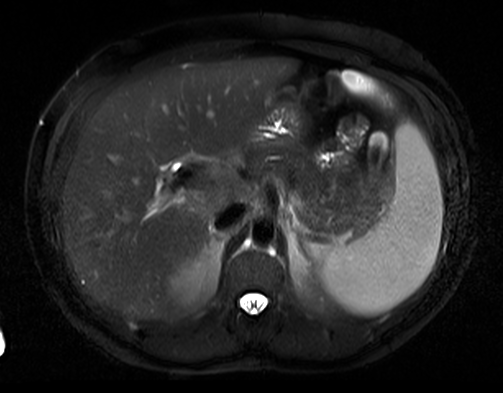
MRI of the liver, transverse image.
T2 with fat suppression.
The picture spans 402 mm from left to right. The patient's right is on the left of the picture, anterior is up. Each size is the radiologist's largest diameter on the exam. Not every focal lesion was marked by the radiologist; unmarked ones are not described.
FINDINGS: There is a 70 mm mass in segment 1. It is slightly brighter than the liver on T2.
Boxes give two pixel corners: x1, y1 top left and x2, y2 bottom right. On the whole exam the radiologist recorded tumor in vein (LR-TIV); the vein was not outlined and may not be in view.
The mass lies within x1=180 y1=162 x2=256 y2=218.
Conclusion: Recorded as hepatocellular carcinoma.